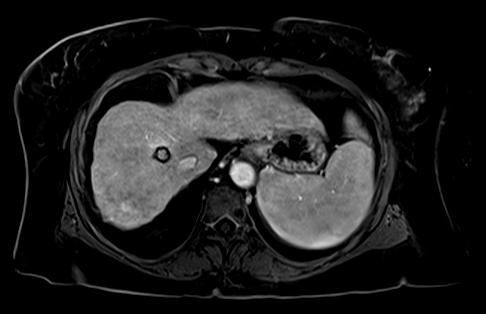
Hepatic MRI, axial image.
T1 fat-sat after contrast, portal venous phase.
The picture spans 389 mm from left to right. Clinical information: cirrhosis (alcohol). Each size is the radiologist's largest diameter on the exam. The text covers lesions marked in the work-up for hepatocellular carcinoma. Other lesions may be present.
FINDINGS: There is a 1.1 cm observation in segment 8. It remains hyperintense to the liver in the portal venous phase without washout and has no enhancing capsule.
Conclusion: On the whole exam it was read as LR-3 (intermediate probability of malignancy). The radiologist's working diagnosis was a dysplastic nodule.